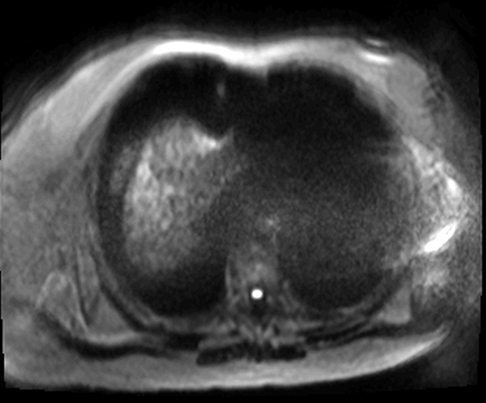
Liver MRI, transverse image.
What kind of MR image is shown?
DWI at high b-value (b = 800).
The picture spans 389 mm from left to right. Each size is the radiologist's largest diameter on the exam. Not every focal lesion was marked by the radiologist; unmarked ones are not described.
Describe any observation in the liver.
This patient had no HCC. Known cirrhosis.